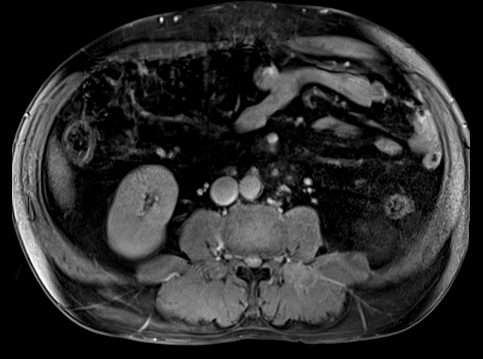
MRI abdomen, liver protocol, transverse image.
Portal venous phase T1 with fat suppression.
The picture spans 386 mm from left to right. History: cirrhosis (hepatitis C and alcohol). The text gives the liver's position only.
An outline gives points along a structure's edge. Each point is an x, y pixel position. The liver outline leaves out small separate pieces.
Liver outline: (52, 149) (54, 149) (60, 156) (69, 171) (70, 183) (68, 202) (63, 202) (60, 199) (50, 173) (50, 156).